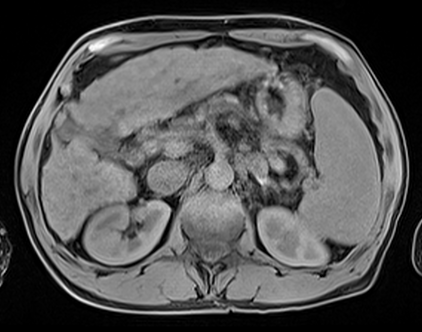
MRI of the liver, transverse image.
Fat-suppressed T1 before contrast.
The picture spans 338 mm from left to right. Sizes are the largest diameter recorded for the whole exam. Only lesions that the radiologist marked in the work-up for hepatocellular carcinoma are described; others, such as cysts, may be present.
Lesion of 29 mm in segment 5. It is about isointense to the liver on pre-contrast T1.